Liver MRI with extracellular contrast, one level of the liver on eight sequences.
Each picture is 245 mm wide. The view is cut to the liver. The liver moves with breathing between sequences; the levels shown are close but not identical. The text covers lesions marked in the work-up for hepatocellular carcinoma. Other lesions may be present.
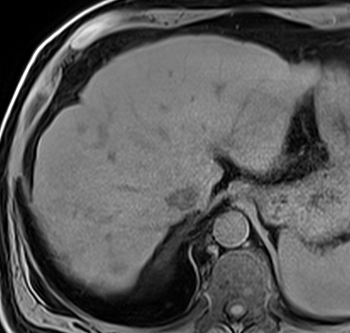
Image 1: Unenhanced T1 fat-sat. A lesion of 12 mm in segment VIII is darker than the liver on pre-contrast T1.
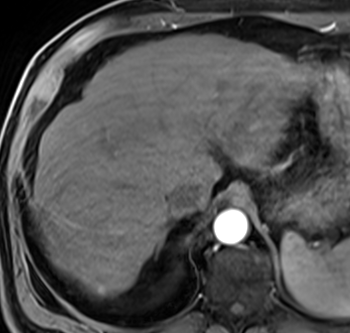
Image 2: Arterial phase, first of three in one breath-hold.
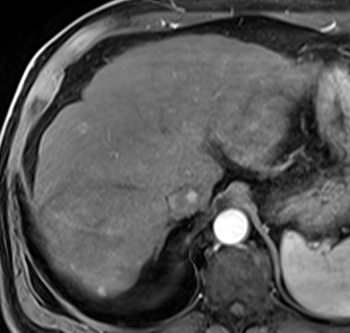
Image 3: Arterial phase, second of three in one breath-hold.
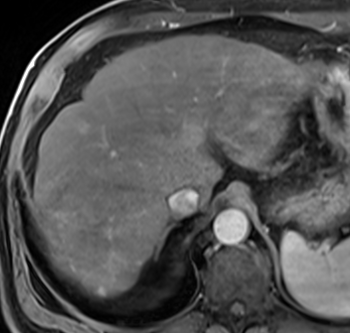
Image 4: Third of three arterial acquisitions. The lesion in segment VIII is brighter than the liver in the arterial phase.
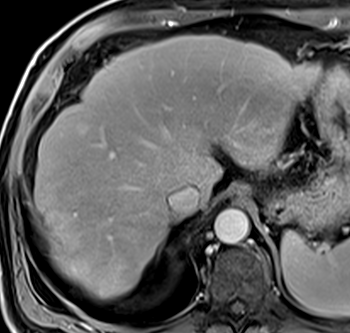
Image 5: Portal venous phase T1 with fat suppression. The lesion in segment VIII shows no washout in the portal venous phase and has no enhancing capsule.
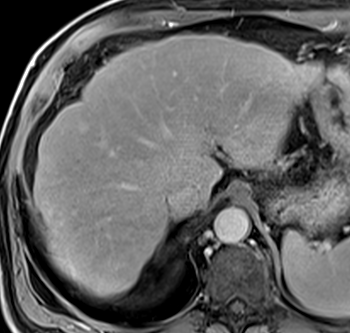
Image 6: Fat-suppressed T1, delayed phase. The lesion in segment VIII shows no washout in the delayed phase.
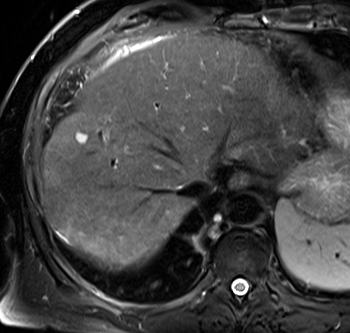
Image 7: T2 with fat suppression. The lesion in segment VIII is brighter than the liver on T2.
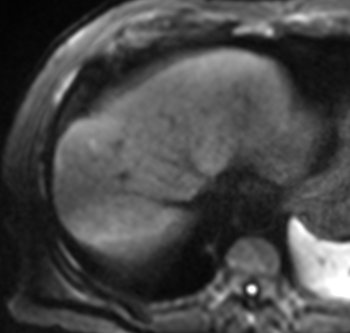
Image 8: DWI at high b-value, b600. The lesion in segment VIII is not visible on high b-value diffusion.
- Impression: 12 mm lesion in segment VIII. LR-2 (probably benign). Final label: hemangioma. Another marked finding is a lesion of 15 mm in segment VII (LR-2, hemangioma).